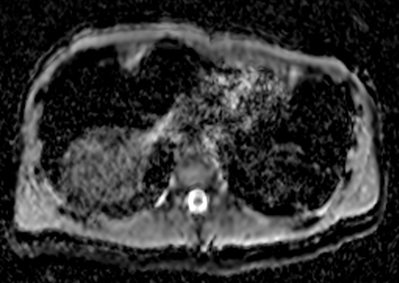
MRI abdomen, liver protocol, apparent diffusion coefficient map, series of seven axial images through the liver, cranial to caudal.
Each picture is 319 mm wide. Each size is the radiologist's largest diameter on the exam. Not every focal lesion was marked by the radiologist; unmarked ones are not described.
1.
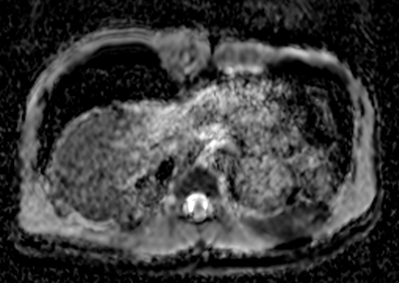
2.
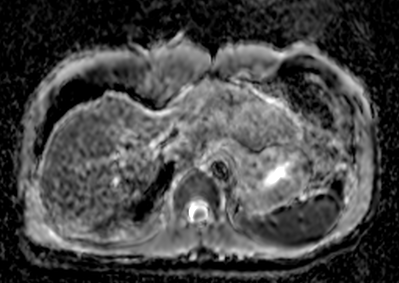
3.
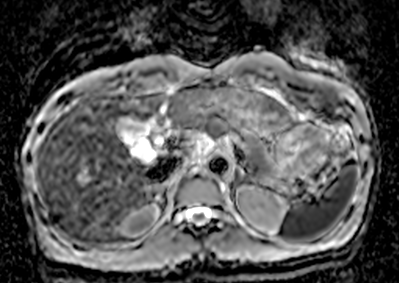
4. A nodule of 18 mm in segment III can be seen on the ADC map.
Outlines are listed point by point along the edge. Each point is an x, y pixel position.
Outline of the nodule: (212, 117) (218, 117) (224, 120) (227, 124) (227, 130) (218, 134) (210, 133) (206, 123).
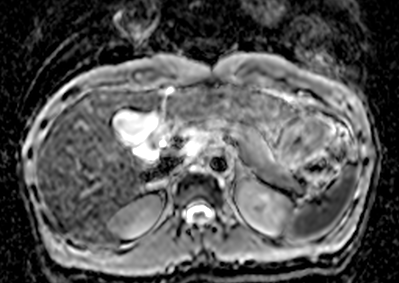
5.
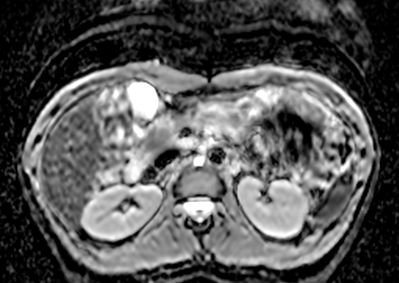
6.
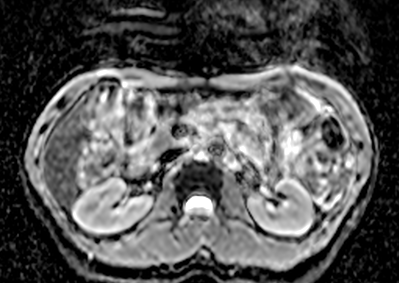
7.
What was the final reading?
One lesion marked on this exam: nodule of 18 mm in segment III, LR-5, biopsy-proven HCC. Recorded pattern: single tumor; Barcelona criteria: very early stage. Background: cirrhosis. Background liver as recorded for the exam: mild cirrhotic distortion.